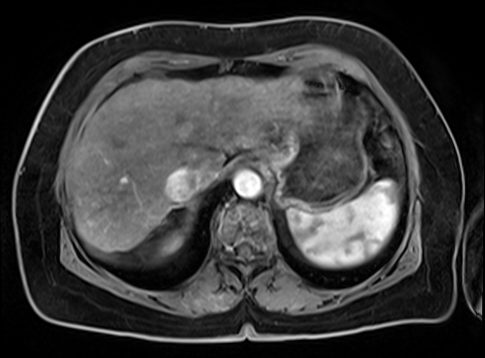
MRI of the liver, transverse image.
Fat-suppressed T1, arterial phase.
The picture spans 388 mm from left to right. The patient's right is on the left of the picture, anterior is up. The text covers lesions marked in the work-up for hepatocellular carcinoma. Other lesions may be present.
{"findings": "A 16 mm nodule in segment 4 is seen. It is hyperintense in the arterial phase."}